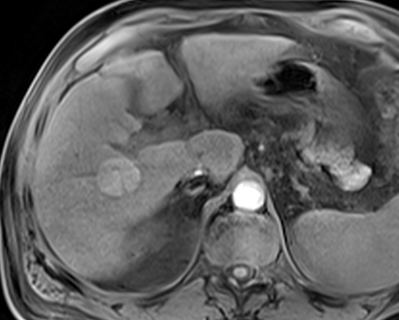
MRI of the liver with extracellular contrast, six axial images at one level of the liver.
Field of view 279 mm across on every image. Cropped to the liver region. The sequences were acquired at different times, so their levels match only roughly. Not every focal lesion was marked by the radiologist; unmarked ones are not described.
(1/6) Pre-contrast T1 with fat suppression. A 3.4 cm lesion in segment 5 is brighter than the liver on pre-contrast T1.
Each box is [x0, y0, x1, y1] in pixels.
Bounding box of the lesion: [97, 158, 140, 195].
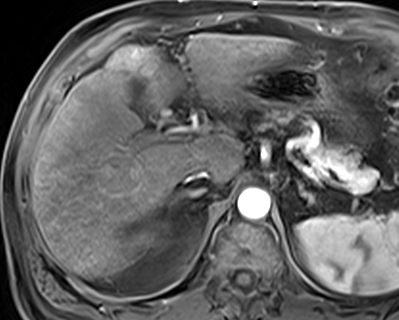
(2/6) Arterial phase T1 with fat suppression. The lesion is about isointense to the liver in the arterial phase. The lesion lies within [97, 155, 140, 194].
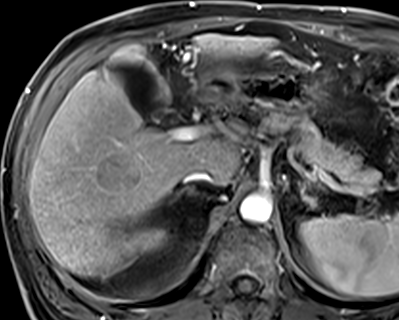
(3/6) Fat-suppressed T1, portal venous phase. The lesion is darker than the liver in the portal venous phase (washout). Bounding box of the lesion: [97, 150, 140, 193].
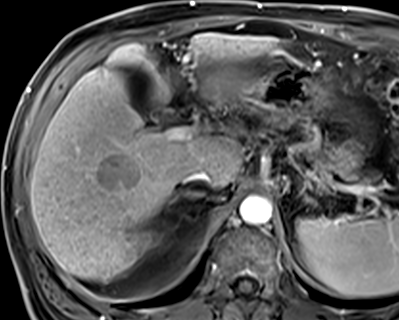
(4/6) Fat-suppressed T1, delayed phase. The lesion is darker than the liver in the delayed phase (washout). The lesion lies within [97, 154, 140, 192].
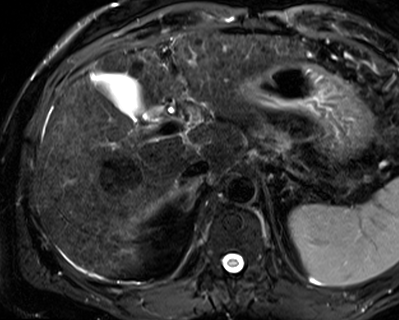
(5/6) T2 with fat suppression. The lesion has low signal on T2. The lesion lies within [99, 157, 141, 194].
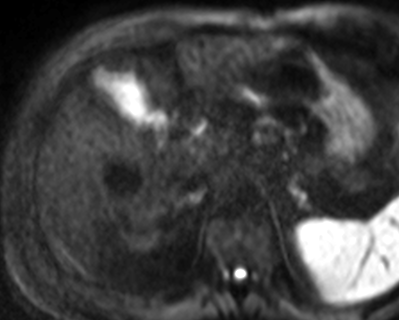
(6/6) DWI at high b-value (b = 600 s/mm²). The lesion is visible on high b-value diffusion. Bounding box of the lesion: [99, 150, 140, 199].
{"findings": "The radiologist also recorded an enhancing capsule. Arterial phase hyperenhancement was recorded for this lesion but is not obvious on these images.", "impression": "3.4 cm lesion in segment 5. Major features: arterial phase hyperenhancement, washout and an enhancing capsule. Also recorded: nodule-in-nodule architecture and fat in the lesion. LI-RADS LR-5. Tissue diagnosis: well differentiated HCC."}